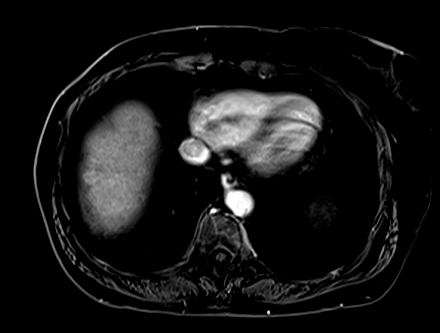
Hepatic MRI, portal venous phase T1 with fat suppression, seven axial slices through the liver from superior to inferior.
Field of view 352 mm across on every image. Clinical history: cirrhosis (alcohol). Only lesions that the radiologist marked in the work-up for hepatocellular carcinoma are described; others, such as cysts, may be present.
1. A 14 mm segment VII nodule is about isointense to the liver in the portal venous phase.
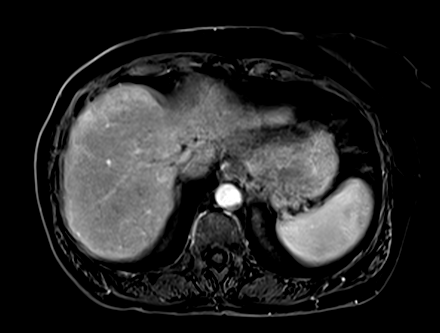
2.
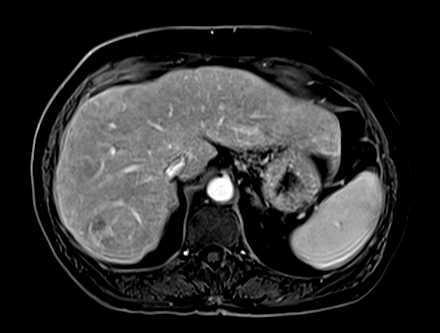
3. A 30 mm mass in segment VII washes out in the portal venous phase.
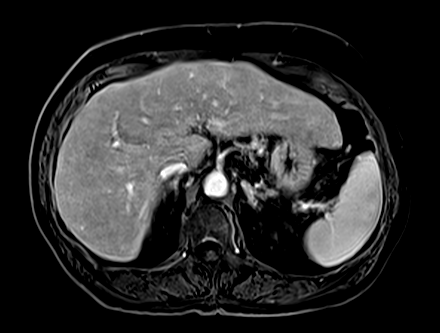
4.
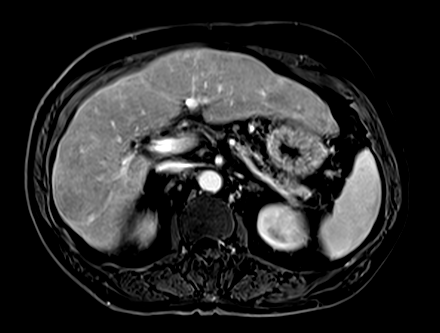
5.
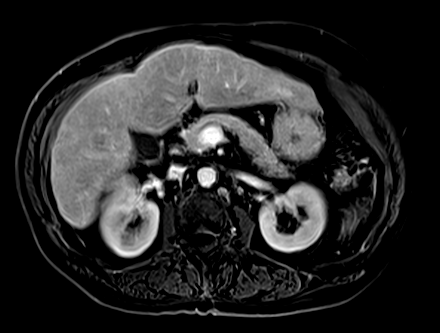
6.
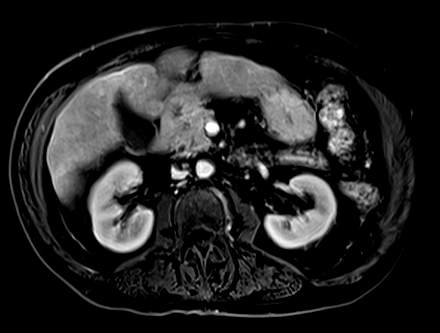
7.
Summary: Two lesions marked on this exam: mass of 30 mm in segment VII, LR-5, HCC by imaging; 14 mm segment VII nodule, LR-5, HCC by imaging. Recorded pattern: multiple tumors; Barcelona criteria: early stage. Background liver as recorded for the exam: moderate cirrhotic distortion.